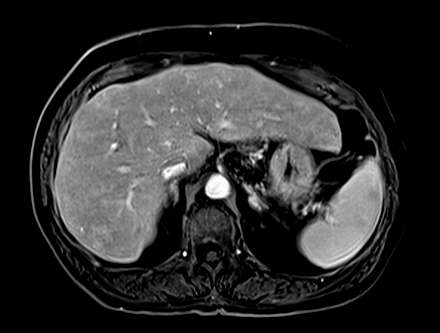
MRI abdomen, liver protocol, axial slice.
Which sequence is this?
Portal venous phase T1 with fat suppression.
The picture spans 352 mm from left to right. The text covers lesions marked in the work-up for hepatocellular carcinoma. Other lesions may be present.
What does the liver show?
There is a 30 mm segment VII observation. It has nearly the same signal as the liver in the portal venous phase. This slice passes off its center. The radiologist also recorded an enhancing capsule in the portal venous phase. Washout in the portal venous phase was recorded for this lesion and is subtle at most on this image.
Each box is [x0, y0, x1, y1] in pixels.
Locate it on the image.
Bounding box of the observation: [95, 225, 110, 245].
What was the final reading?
On the whole exam it was read as LR-5 (definitely HCC). HCC by imaging criteria.